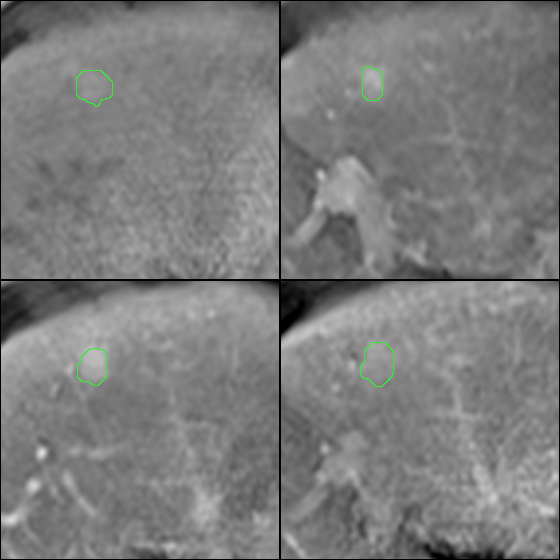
MRI abdomen, liver protocol with extracellular contrast, a panel of four enlarged axial views of the same region.
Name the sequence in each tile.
Top row, left to right: pre-contrast T1; arterial phase. Bottom row: portal venous phase; delayed phase.
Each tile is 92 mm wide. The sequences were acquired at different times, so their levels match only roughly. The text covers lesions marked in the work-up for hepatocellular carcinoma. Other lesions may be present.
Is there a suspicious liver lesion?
This image shows an observation in segment 2. It is about isointense to the liver on pre-contrast T1. It enhances more than the liver in the arterial phase. It remains hyperintense to the liver in the portal venous phase without washout and shows no capsule. It shows no washout in the delayed phase. These views pass off its widest part.
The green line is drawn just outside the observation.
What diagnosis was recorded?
Observation in segment 2. Major features: arterial phase hyperenhancement. LI-RADS category LR-4 (probably HCC). The major features alone give LR-3; ancillary features allow a step up to LR-4. Recorded as a presumed dysplastic nodule; not diagnosed as HCC.